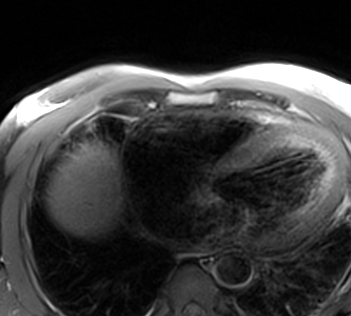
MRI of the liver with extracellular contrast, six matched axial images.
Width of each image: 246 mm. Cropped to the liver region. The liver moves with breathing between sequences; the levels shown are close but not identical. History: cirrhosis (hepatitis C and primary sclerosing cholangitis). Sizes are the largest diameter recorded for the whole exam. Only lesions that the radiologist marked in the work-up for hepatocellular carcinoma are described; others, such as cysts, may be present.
Image 1: T2 fat-sat.
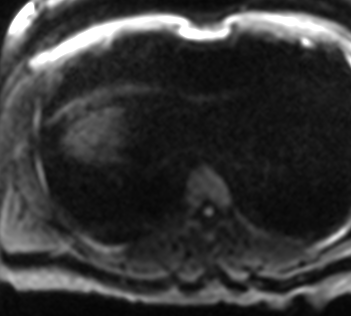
Image 2: Diffusion-weighted, high b-value, b800.
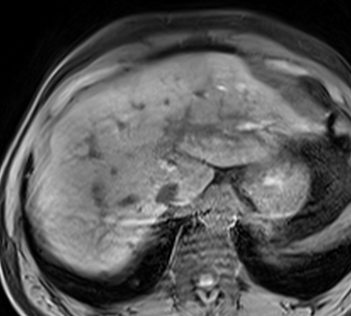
Image 3: Pre-contrast T1 with fat suppression.
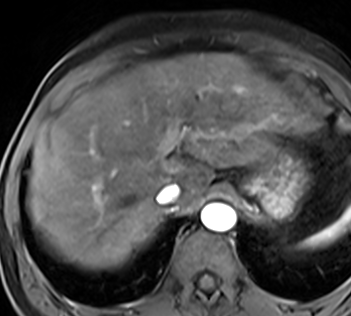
Image 4: Fat-suppressed T1, arterial phase.
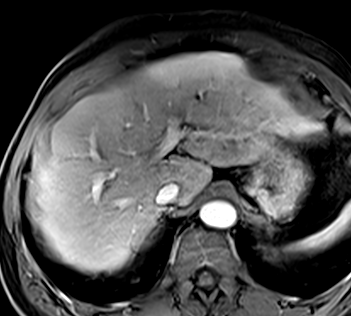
Image 5: Fat-suppressed T1, portal venous phase.
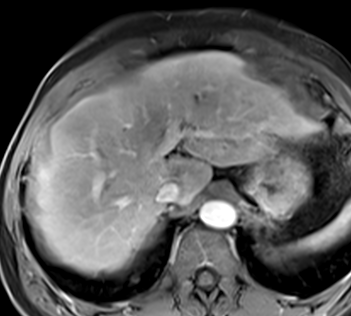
Image 6: Fat-suppressed T1, delayed phase.
Summary: No HCC was found on this exam.